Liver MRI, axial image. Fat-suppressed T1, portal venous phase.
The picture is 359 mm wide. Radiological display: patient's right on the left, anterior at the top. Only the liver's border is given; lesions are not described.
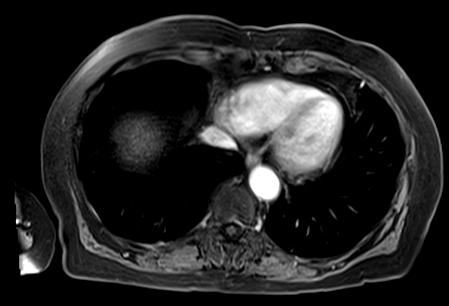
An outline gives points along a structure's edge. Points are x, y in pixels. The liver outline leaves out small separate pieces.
Liver outline: 135,106 157,109 165,116 172,127 166,150 154,165 148,169 147,172 142,174 129,171 121,166 108,147 108,132 113,119 121,111.